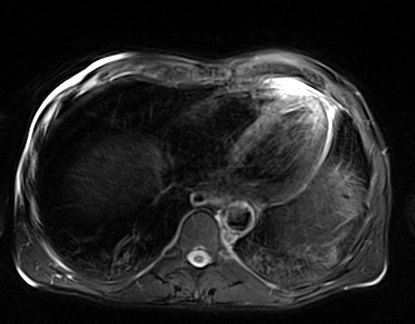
Liver MRI, axial image.
Fat-suppressed T2.
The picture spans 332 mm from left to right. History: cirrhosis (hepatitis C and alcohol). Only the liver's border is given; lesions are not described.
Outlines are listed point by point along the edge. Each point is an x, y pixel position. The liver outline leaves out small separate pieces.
The outline of the liver runs through 110,144 127,144 129,146 134,146 139,151 139,167 137,169 136,184 124,196 104,206 97,207 79,198 74,189 74,177 77,169 85,158 96,150.